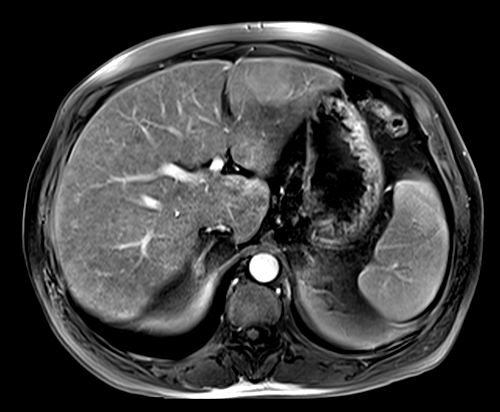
Hepatic MRI, transverse image.
Portal venous phase T1 with fat suppression.
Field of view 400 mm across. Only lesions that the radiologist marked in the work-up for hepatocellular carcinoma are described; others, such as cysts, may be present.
Reading: This image shows a 42 mm lesion in segment 3. It is brighter than the liver in the portal venous phase. It is cut away from its widest part here. An enhancing capsule in the portal venous phase was recorded for this lesion. Washout in the portal venous phase was recorded for this lesion but is not obvious on this image.
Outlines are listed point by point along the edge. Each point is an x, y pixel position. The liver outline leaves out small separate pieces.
Outline of the lesion: (267, 72) (277, 72) (284, 77) (286, 82) (286, 97) (282, 103) (264, 103) (257, 98) (254, 92) (254, 80) (258, 76).
Conclusion: On the whole exam it was read as LI-RADS category LR-5 (definitely HCC). HCC by imaging criteria.
Liver outline: (234, 54) (265, 54) (275, 57) (317, 61) (337, 71) (342, 77) (342, 85) (339, 94) (324, 106) (278, 152) (270, 167) (265, 170) (272, 193) (272, 202) (267, 221) (255, 239) (242, 248) (235, 248) (225, 236) (213, 231) (204, 253) (165, 287) (137, 320) (112, 320) (104, 317) (90, 309) (77, 296) (60, 273) (54, 257) (52, 249) (52, 214) (54, 212) (55, 177) (60, 162) (79, 134) (82, 124) (118, 85) (134, 82) (161, 69) (183, 65) (200, 58) (223, 57).